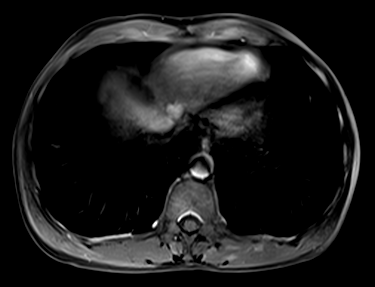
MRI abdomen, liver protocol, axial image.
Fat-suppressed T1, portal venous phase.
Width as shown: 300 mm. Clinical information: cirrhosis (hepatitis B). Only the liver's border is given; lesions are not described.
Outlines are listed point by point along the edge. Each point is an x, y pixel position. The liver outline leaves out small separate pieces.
Liver outline: 113,66 121,66 140,77 153,78 172,74 183,80 174,105 168,112 168,116 163,126 157,131 137,135 123,141 116,141 105,129 99,114 96,96 98,94 99,80 102,74 108,68.